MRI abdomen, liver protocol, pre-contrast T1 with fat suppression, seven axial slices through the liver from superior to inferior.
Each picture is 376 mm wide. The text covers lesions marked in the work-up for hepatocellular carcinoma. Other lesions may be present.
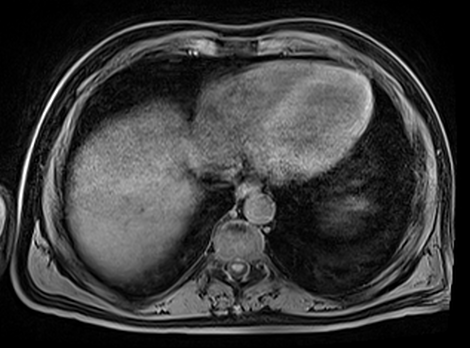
Image 1 of 7
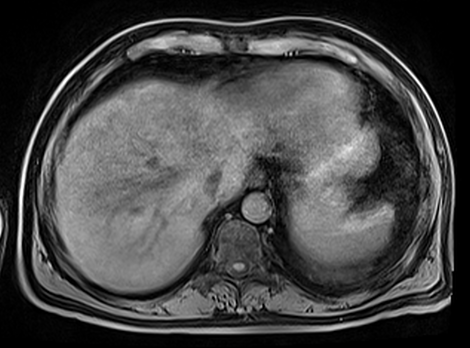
Image 2 of 7
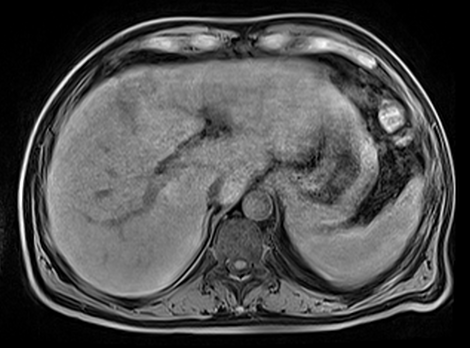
Image 3 of 7
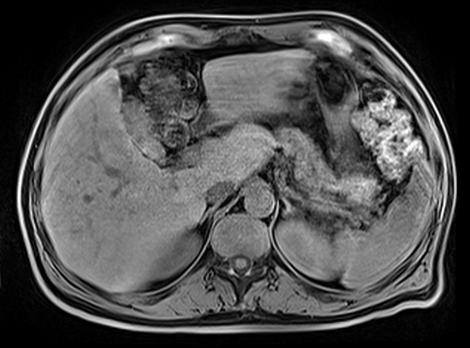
Image 4 of 7
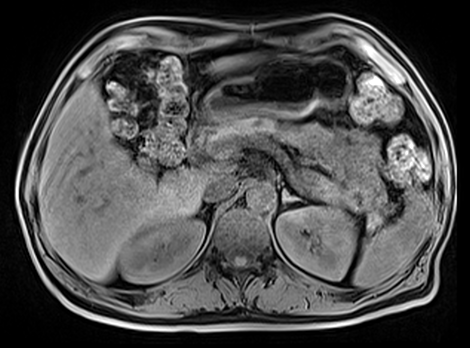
Image 5 of 7
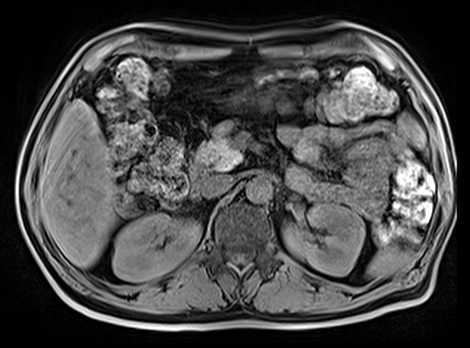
Image 6 of 7
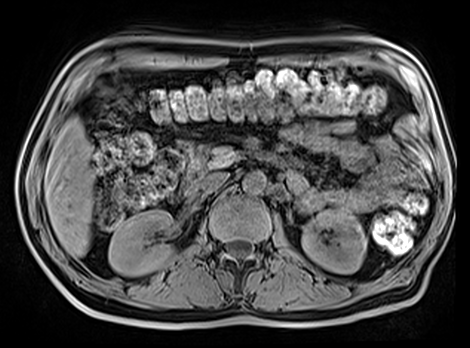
Image 7 of 7
Impression: No HCC was found on this exam. Known cirrhosis.